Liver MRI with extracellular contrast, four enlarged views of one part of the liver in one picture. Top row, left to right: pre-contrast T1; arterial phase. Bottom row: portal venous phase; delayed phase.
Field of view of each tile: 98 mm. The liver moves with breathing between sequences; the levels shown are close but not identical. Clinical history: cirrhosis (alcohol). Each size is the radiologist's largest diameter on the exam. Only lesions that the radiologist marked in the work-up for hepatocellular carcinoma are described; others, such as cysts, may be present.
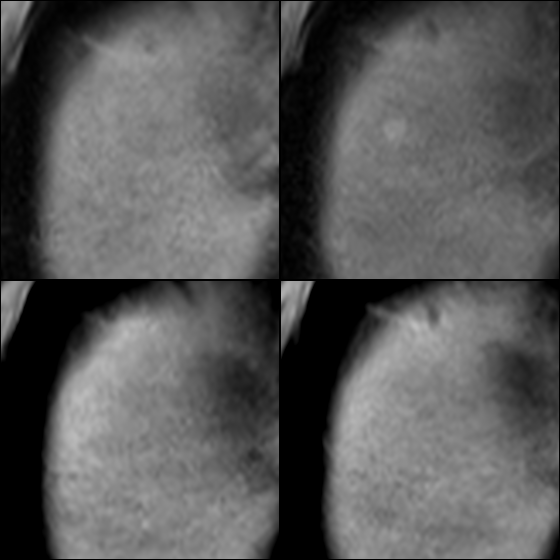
- Findings: This image shows a 9 mm segment VIII observation. It is hyperenhancing in the arterial phase. It is not visible on pre-contrast T1.
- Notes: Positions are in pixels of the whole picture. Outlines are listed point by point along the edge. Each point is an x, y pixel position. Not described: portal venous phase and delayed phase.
- Position: On the arterial phase tile, the outline of the observation runs through (393, 116) (404, 117) (407, 132) (400, 139) (385, 131) (385, 121).
- Impression: Observation of 9 mm in segment VIII. Major LI-RADS features recorded: arterial phase hyperenhancement and washout. LR-4 (probably HCC). Recorded as a presumed dysplastic nodule; not diagnosed as HCC.